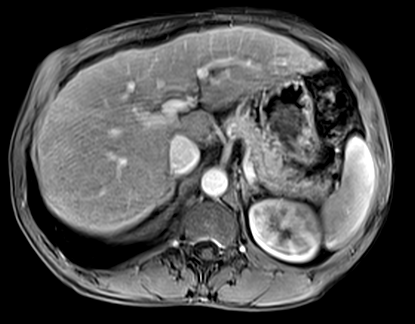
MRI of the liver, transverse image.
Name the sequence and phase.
Fat-suppressed T1, portal venous phase.
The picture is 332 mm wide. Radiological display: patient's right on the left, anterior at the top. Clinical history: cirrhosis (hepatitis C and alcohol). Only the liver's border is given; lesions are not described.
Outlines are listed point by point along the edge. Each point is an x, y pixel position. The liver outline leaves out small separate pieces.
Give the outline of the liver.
The outline of the liver runs through 224,29 249,29 251,31 270,35 297,47 312,59 322,63 322,65 316,70 288,71 261,86 246,89 224,104 211,107 206,105 203,101 203,93 212,83 212,71 209,66 203,62 196,64 196,89 193,92 179,93 177,95 159,99 135,117 137,123 144,129 170,130 166,142 165,185 153,203 135,215 112,223 95,223 93,221 78,220 62,212 50,197 47,188 44,185 43,172 41,170 40,163 40,148 47,117 50,111 74,81 87,71 121,54 129,53 131,51 157,50 175,44 187,37 209,34 211,32 222,31. Another part of it: 199,112 206,115 209,121 209,128 202,139 197,139 184,128 184,118 187,115 193,115.